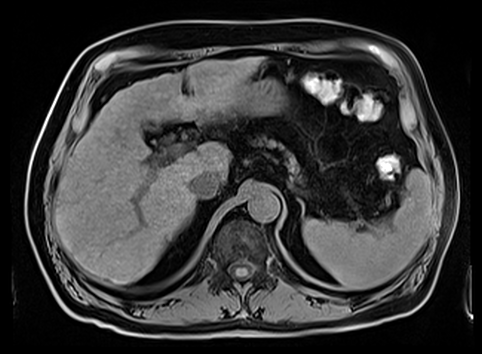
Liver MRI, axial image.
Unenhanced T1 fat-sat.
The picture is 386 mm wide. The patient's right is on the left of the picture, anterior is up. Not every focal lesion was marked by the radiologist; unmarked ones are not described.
A 10 mm nodule in segment III is seen. It has low signal on pre-contrast T1.
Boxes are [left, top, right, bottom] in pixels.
Bounding box of the nodule: [197, 89, 204, 97]. On the whole exam it was read as LR-5 (definitely HCC). HCC by imaging criteria.